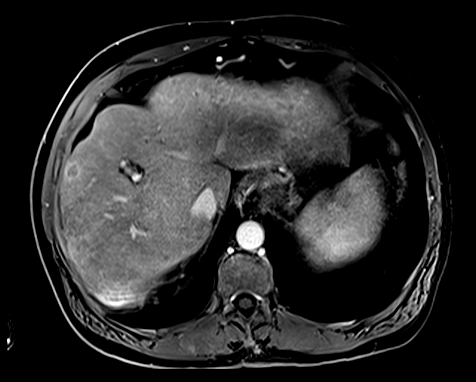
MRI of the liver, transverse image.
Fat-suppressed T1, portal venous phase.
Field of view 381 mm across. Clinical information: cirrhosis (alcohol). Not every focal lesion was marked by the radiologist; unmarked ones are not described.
{"findings": "There is a 15 mm lesion in segment VIII. It shows subtle washout in the portal venous phase and has an enhancing capsule.",
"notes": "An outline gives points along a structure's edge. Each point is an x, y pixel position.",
"position": "The outline of the lesion runs through 70,163 77,164 79,168 79,175 77,177 67,178 65,175 65,169.", "impression": "Reading of the full exam: LI-RADS LR-5. HCC by imaging criteria."}